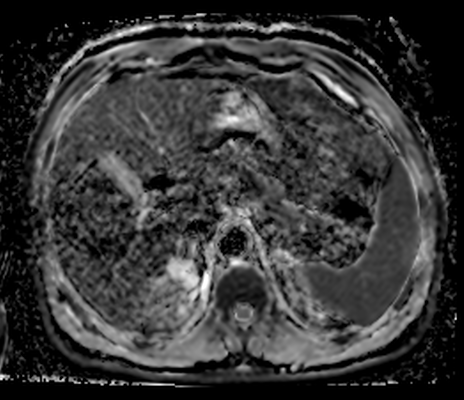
Hepatic MRI, axial slice.
Apparent diffusion coefficient map.
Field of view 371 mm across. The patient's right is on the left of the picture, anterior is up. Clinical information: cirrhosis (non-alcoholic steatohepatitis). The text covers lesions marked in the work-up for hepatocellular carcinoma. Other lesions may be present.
No HCC was found on this exam.